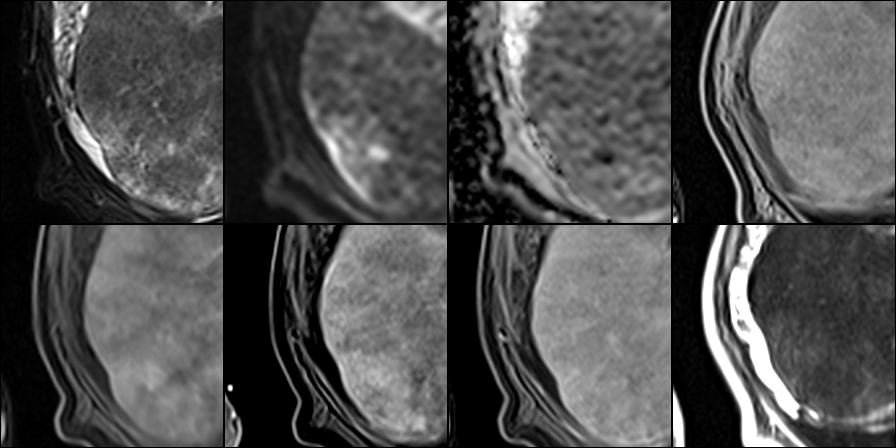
MRI of the liver with extracellular contrast, a panel of eight enlarged axial views of the same region.
Top row, left to right: fat-suppressed T2; high-b DWI; ADC map; pre-contrast T1. Bottom row: arterial phase; portal venous phase; delayed phase; T2 HASTE.
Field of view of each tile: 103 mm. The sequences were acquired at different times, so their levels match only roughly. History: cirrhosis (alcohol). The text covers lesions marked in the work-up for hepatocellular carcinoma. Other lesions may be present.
Reading: This image shows a 13 mm observation in segment VII. It is brighter than the liver on high b-value diffusion. It has a lower ADC than the liver. It is hyperenhancing in the arterial phase. It remains hyperintense to the liver in the portal venous phase without washout and has no enhancing capsule. It shows subtle washout in the delayed phase. It cannot be told from the liver on pre-contrast T1. It restricts diffusion: bright at high b-value and dark on the ADC map.
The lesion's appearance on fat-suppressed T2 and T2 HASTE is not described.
Summary: 13 mm observation in segment VII. LI-RADS category LR-5 (definitely HCC). Tissue diagnosis: moderately differentiated HCC.